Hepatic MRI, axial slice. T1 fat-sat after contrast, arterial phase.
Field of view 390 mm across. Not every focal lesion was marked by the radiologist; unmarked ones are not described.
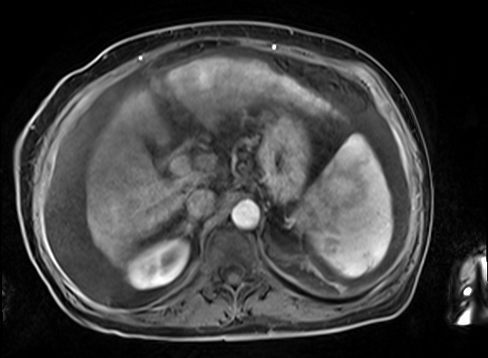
An 18 mm observation in segment 3 is seen. It shows arterial phase hyperenhancement. This slice passes off its center.
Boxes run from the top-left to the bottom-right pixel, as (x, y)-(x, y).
The observation lies within (199, 74)-(208, 87). On the whole exam it was read as LR-5 (definitely HCC). HCC by imaging criteria.